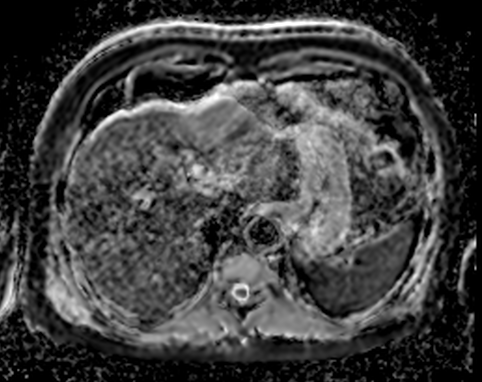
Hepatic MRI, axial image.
Apparent diffusion coefficient map.
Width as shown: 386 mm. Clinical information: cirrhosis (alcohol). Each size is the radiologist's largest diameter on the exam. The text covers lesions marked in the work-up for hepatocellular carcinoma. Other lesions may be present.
Description: Observation of 62 mm in segments 2 and 3. It can be seen on the ADC map. It is cut away from its widest part here.
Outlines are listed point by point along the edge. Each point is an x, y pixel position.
Outline of the observation: (225, 100) (233, 101) (251, 114) (253, 124) (244, 135) (229, 142) (223, 144) (204, 144) (200, 142) (195, 137) (189, 121) (194, 115) (204, 112) (208, 108).